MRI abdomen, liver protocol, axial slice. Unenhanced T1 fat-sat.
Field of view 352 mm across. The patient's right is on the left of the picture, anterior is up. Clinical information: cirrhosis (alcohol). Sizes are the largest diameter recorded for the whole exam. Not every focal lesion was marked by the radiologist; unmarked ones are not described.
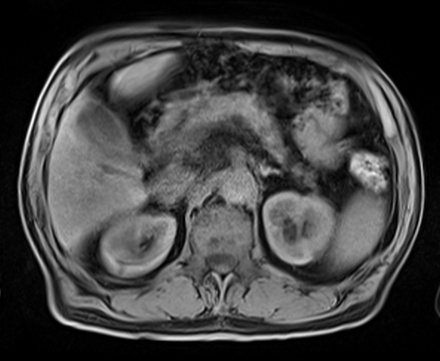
3.0 cm segment 5 lesion. It is about isointense to the liver on pre-contrast T1. This slice passes off its center.
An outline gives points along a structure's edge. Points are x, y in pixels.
The outline of the lesion runs through 77,178 83,178 89,181 89,185 91,187 90,196 71,196 71,185. Reading of the full exam: LR-5 (definitely HCC). HCC by imaging criteria.